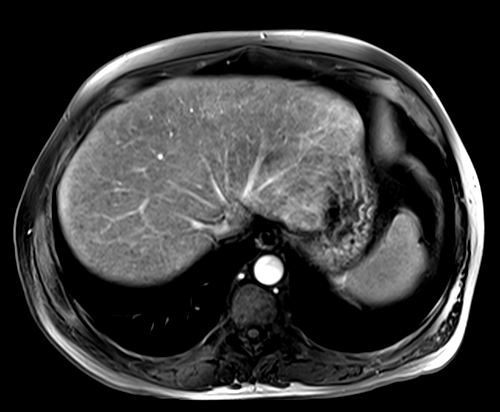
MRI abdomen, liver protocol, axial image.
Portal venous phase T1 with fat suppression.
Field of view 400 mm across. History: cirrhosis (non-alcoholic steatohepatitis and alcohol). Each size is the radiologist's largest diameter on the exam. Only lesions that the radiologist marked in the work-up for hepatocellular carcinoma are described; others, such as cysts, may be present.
{"findings": "28 mm lesion in segment II. It is darker than the liver in the portal venous phase (washout). An enhancing capsule in the portal venous phase was recorded for this lesion.",
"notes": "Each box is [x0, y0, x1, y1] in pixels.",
"position": "The lesion lies within [285, 210, 319, 228]."}